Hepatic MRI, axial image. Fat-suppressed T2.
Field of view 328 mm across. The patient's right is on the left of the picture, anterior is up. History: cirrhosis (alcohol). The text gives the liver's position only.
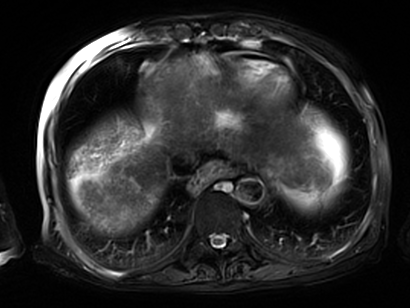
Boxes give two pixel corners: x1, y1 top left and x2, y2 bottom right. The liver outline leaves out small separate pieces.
Bounding box of the liver: x1=83 y1=58 x2=329 y2=214.